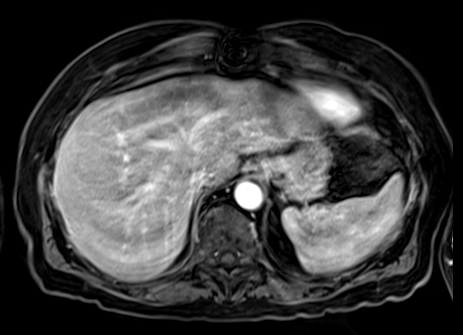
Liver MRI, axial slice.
Fat-suppressed T1, portal venous phase.
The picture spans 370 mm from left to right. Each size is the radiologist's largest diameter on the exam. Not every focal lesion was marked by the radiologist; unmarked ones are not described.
Reading: This image shows an observation in segments II and IV. It is about isointense to the liver in the portal venous phase. An enhancing capsule in the portal venous phase was recorded for this lesion. Washout in the portal venous phase was recorded for this lesion and is subtle at most on this image.
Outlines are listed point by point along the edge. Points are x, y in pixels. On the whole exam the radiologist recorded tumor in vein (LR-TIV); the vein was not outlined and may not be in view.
The outline of the observation runs through 198,123 209,123 219,127 222,133 222,141 221,146 215,155 208,153 194,153 191,150 190,131 192,127.